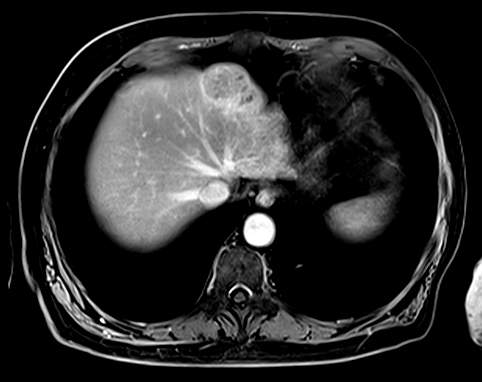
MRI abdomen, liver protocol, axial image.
T1 fat-sat after contrast, delayed phase.
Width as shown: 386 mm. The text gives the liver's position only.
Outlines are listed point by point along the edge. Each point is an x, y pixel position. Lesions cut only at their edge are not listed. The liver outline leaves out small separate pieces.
The outline of the liver runs through 210,63 232,63 241,66 246,69 271,96 278,112 284,120 284,123 295,140 295,145 298,149 298,174 296,177 292,178 243,179 234,186 218,206 211,209 195,224 187,237 172,248 166,251 161,251 157,254 130,254 125,252 114,246 108,240 105,232 97,224 93,208 86,192 86,157 89,153 94,130 99,121 103,107 110,99 111,95 135,75 143,74 155,69 198,69.